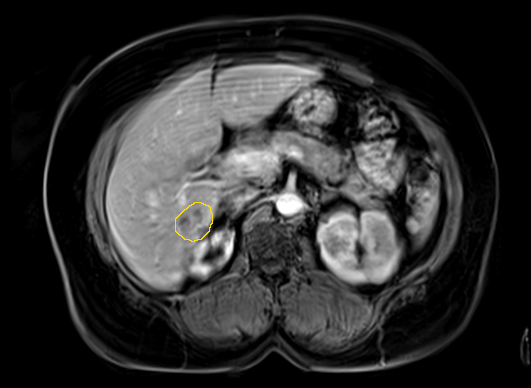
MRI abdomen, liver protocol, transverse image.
T1 fat-sat after contrast, portal venous phase.
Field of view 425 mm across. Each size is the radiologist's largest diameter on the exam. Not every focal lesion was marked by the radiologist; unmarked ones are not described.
{"findings": "A 3.0 cm lesion in segment VII is seen. It washes out in the portal venous phase.",
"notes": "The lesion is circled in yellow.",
"impression": "Reading of the full exam: LR-5 (definitely HCC). Tissue diagnosis: well differentiated HCC."}